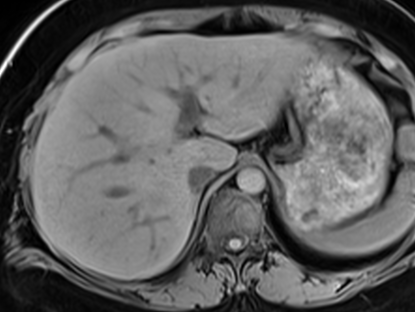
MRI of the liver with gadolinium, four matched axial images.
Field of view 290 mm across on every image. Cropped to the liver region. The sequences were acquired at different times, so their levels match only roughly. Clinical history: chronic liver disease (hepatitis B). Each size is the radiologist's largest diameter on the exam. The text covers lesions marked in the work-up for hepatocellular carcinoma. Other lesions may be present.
Image 1 of 4: Fat-suppressed T1 before contrast. A 21 mm observation in segment 7 is darker than the liver on pre-contrast T1.
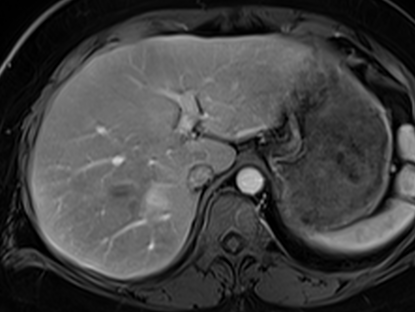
Image 2 of 4: Arterial phase T1 with fat suppression. The observation enhances more than the liver in the arterial phase.
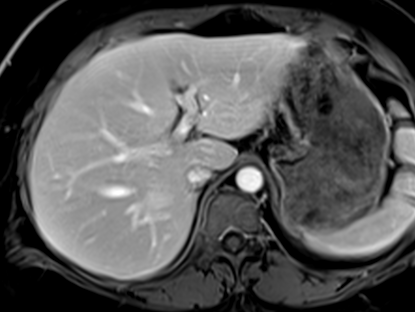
Image 3 of 4: Portal venous phase T1 with fat suppression. The observation is brighter than the liver in the portal venous phase and has no enhancing capsule.
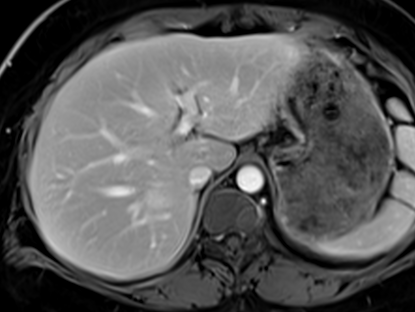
Image 4 of 4: Delayed phase T1 with fat suppression. The observation is brighter than the liver in the delayed phase.
Reading: The radiologist also recorded washout, which is hard to see on these images.
IMPRESSION: Observation of 21 mm in segment 7. LI-RADS LR-5. Biopsy: well differentiated hepatocellular carcinoma.